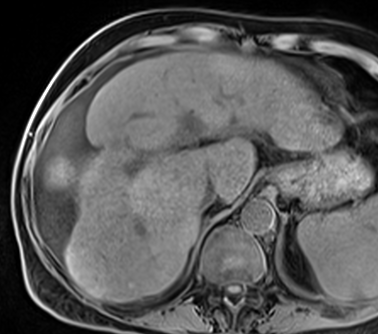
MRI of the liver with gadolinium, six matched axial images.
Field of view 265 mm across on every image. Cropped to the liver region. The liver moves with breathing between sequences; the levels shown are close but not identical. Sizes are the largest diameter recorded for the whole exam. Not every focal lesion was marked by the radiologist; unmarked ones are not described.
1. Unenhanced T1 fat-sat.
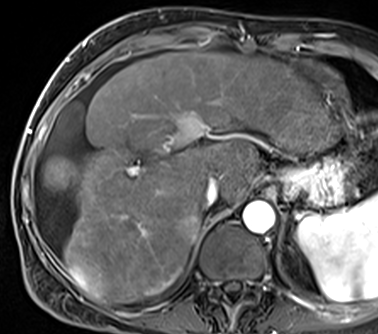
2. Fat-suppressed T1, arterial phase.
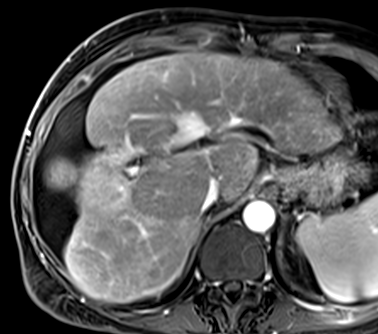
3. T1 fat-sat after contrast, portal venous phase.
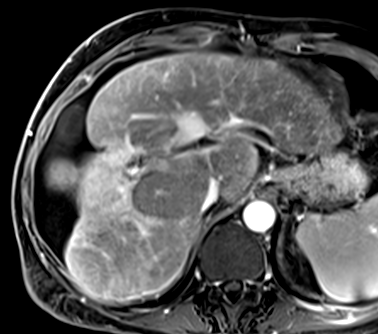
4. T1 fat-sat after contrast, delayed phase.
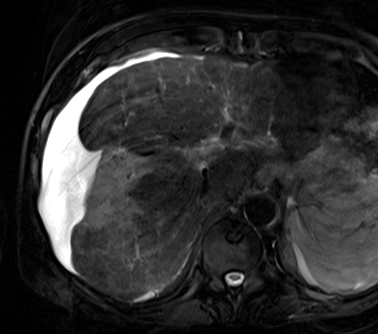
5. Fat-suppressed T2.
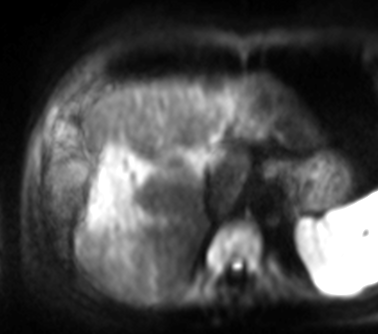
6. Diffusion-weighted, high b-value (b = 600 s/mm²).
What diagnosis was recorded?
No hepatocellular carcinoma was diagnosed in this patient. The liver is cirrhotic.